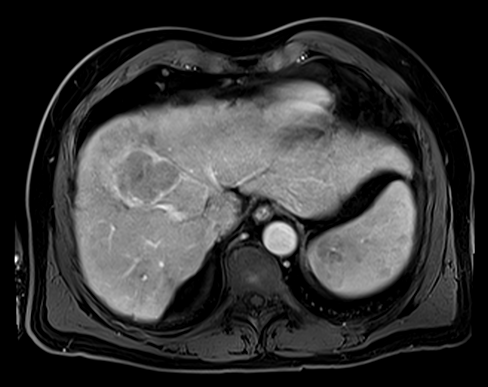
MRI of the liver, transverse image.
Fat-suppressed T1, portal venous phase.
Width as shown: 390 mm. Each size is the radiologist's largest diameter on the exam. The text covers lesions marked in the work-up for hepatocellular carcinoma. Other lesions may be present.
70 mm segment VIII observation. It shows washout in the portal venous phase and has an enhancing capsule.
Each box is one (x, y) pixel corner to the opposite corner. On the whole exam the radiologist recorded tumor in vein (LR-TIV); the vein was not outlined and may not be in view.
Position of the observation: (107, 150) to (178, 208).